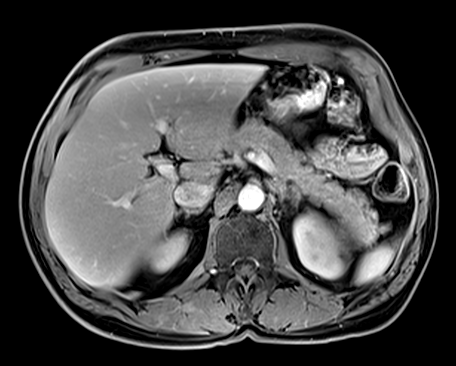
Liver MRI, transverse image.
Fat-suppressed T1, portal venous phase.
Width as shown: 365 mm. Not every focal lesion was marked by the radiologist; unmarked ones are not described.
- Impression: No HCC was found on this exam. Chronic liver disease without cirrhosis.
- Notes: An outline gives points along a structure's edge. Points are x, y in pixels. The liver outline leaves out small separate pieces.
Liver outline: (209, 65) (264, 68) (236, 102) (231, 112) (227, 123) (227, 132) (217, 154) (217, 162) (220, 167) (217, 179) (197, 180) (187, 177) (182, 172) (184, 163) (196, 163) (198, 160) (183, 154) (170, 145) (167, 141) (167, 131) (173, 125) (173, 122) (167, 116) (156, 117) (151, 122) (151, 130) (157, 136) (157, 144) (142, 153) (142, 161) (147, 168) (147, 172) (139, 180) (126, 187) (114, 200) (113, 205) (121, 209) (127, 209) (136, 200) (151, 191) (172, 188) (172, 212) (163, 226) (157, 230) (138, 260) (121, 278) (115, 281) (93, 281) (87, 278) (66, 260) (51, 236) (48, 225) (48, 192) (53, 179) (54, 168) (87, 113) (91, 100) (106, 86) (123, 78) (144, 72).